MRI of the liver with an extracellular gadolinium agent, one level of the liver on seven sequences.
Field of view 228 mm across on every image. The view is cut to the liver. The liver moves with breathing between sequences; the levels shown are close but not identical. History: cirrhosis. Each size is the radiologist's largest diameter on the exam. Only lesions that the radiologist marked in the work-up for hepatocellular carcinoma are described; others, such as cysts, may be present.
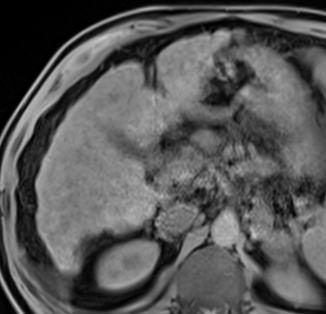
1. Fat-suppressed T1 before contrast.
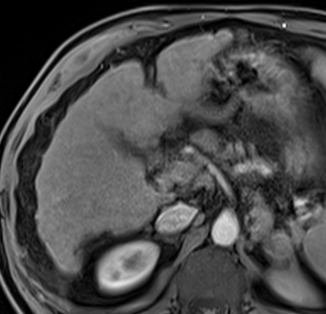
2. Arterial phase T1 with fat suppression.
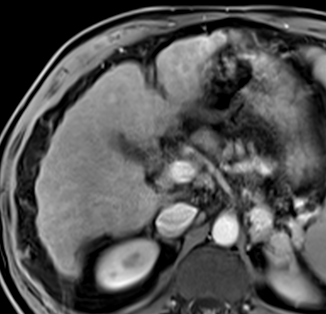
3. Portal venous phase T1 with fat suppression.
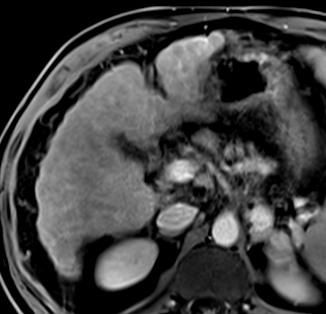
4. T1 fat-sat after contrast, delayed phase.
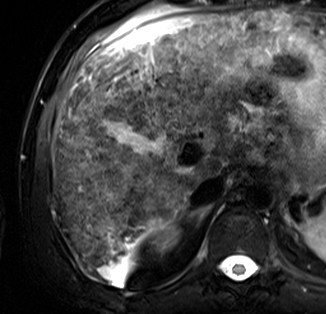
5. T2 fat-sat.
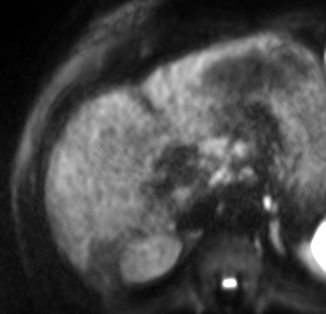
6. Diffusion-weighted, high b-value (b = 800).
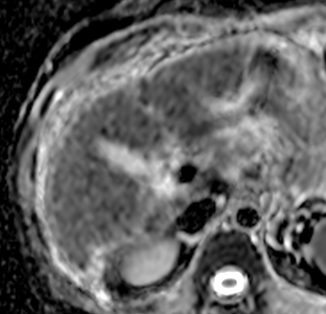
7. ADC map.
No HCC was found on this exam.